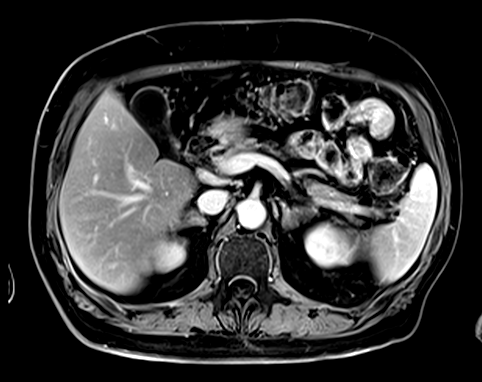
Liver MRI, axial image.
T1 fat-sat after contrast, delayed phase.
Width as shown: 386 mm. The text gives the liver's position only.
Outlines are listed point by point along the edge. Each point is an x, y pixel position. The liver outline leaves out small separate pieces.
The outline of the liver runs through 112,97 118,97 120,99 123,107 131,118 131,121 148,141 156,156 195,184 195,191 190,202 185,207 185,210 157,240 149,254 137,285 131,288 112,287 104,284 101,279 94,275 89,267 83,263 72,246 66,234 63,224 63,215 61,213 66,157 72,149 79,131 97,106.